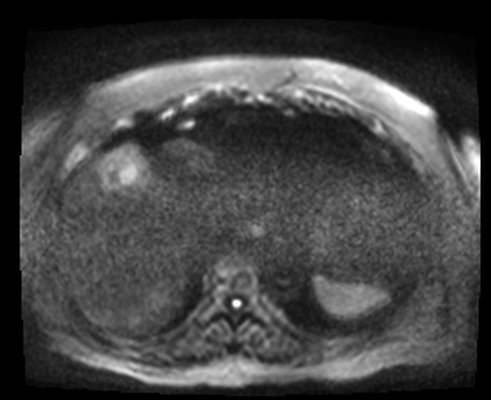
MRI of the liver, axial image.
DWI at high b-value (b = 800 s/mm²).
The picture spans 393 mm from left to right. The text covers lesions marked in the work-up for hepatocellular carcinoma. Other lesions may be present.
This image shows a mass of 5.7 cm in segment VIII. It is hyperintense on high b-value diffusion. This slice passes off its center.
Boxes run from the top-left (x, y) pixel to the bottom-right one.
Bounding box of the mass: (99, 143) to (148, 188). On the whole exam it was read as LR-5, definitely HCC. Diagnosed as hepatocellular carcinoma on imaging.